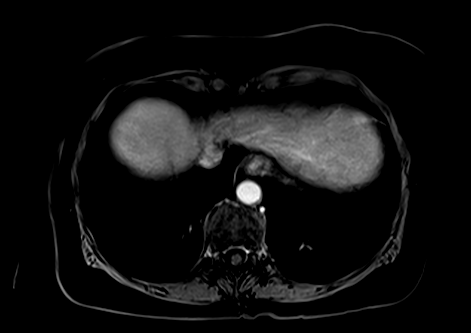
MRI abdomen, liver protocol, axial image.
Portal venous phase T1 with fat suppression.
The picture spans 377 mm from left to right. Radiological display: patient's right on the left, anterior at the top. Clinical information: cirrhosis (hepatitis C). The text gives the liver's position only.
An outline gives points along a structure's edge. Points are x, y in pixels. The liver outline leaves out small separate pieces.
The outline of the liver runs through 153,97 158,97 171,102 182,114 192,121 204,120 226,112 246,111 248,109 287,109 298,108 300,106 321,109 328,106 348,106 365,117 377,133 383,154 383,166 379,174 370,183 364,186 357,187 352,190 329,190 308,181 293,177 280,166 279,162 272,154 243,144 239,141 233,141 221,148 216,144 206,144 196,154 193,162 187,168 176,174 142,175 115,154 112,148 111,130 114,124 133,105 142,100.